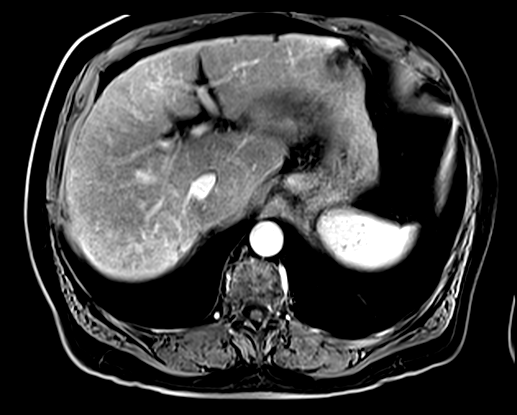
Liver MRI, axial image.
Delayed phase T1 with fat suppression.
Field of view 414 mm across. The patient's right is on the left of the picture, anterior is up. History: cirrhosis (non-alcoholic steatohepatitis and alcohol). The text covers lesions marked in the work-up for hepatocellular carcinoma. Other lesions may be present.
- Findings: 28 mm nodule in segment VII. It is partly darker than the liver in the delayed phase (subtle washout).